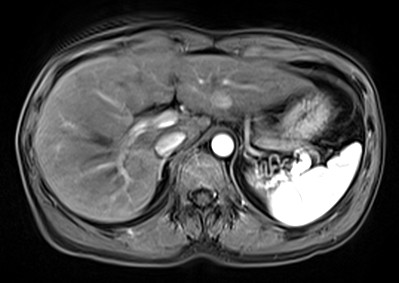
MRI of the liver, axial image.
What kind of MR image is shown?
Fat-suppressed T1, arterial phase.
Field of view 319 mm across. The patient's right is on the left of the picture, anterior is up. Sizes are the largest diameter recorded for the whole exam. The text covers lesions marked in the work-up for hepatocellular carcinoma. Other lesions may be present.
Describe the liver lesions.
1.8 cm segment 3 lesion. It enhances more than the liver in the arterial phase.